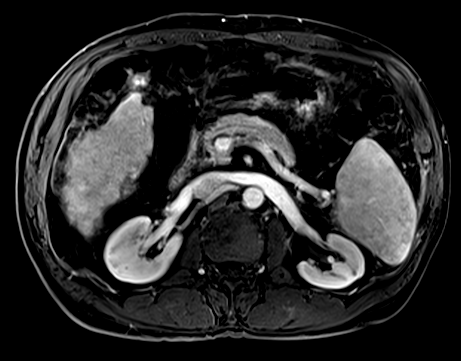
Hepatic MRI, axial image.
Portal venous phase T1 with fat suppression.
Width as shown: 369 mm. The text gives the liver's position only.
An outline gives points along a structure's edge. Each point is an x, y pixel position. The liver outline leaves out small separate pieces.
The liver's border passes through 131,94 139,94 141,96 140,102 150,111 150,151 143,166 132,180 131,188 126,193 119,194 116,199 107,203 101,209 101,212 95,218 92,233 87,234 81,229 80,221 76,217 73,218 71,216 68,209 69,204 64,199 64,189 68,181 68,158 75,144 81,137 86,133 95,132 100,129 124,100.